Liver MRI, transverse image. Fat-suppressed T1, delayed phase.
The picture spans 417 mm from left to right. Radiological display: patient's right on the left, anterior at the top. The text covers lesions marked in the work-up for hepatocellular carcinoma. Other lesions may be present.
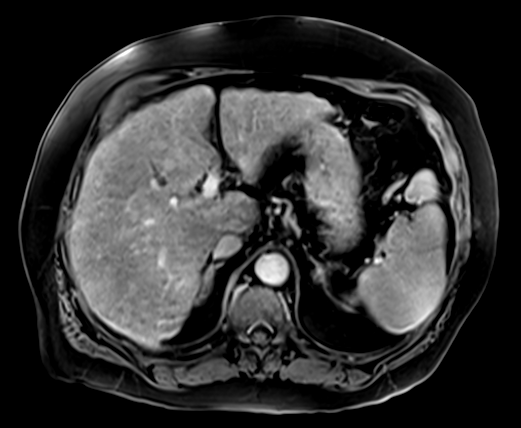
Description: There is a lesion of 14 mm in segment 5. It has nearly the same signal as the liver in the delayed phase and is bordered by an enhancing capsule. The radiologist also recorded washout in the delayed phase, which is at most subtle on this image. A lesion of 15 mm in segment 4 is seen. It is brighter than the liver in the delayed phase and shows no capsule. It is cut away from its widest part here. The radiologist also recorded washout in the delayed phase, which is hard to see on this image.
IMPRESSION: Whole exam. The lesion in segment 5: LR-5, HCC by imaging. The lesion in segment 4: LR-4, presumed dysplastic nodule.